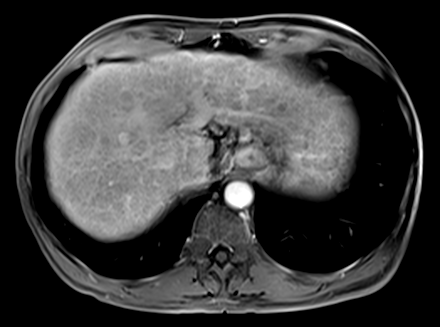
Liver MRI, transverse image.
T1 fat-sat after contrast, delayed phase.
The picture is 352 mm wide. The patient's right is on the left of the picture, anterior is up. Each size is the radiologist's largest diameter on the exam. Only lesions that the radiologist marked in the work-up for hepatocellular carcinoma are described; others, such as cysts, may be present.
FINDINGS: There is a 17 mm segment 1 nodule. It has nearly the same signal as the liver in the delayed phase. The radiologist also recorded an enhancing capsule in the delayed phase. Washout in the delayed phase was recorded for this lesion and is subtle at most on this image.
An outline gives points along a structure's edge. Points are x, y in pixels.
The outline of the nodule runs through 201,169 206,169 210,171 211,174 202,182 197,182 193,178 193,173.